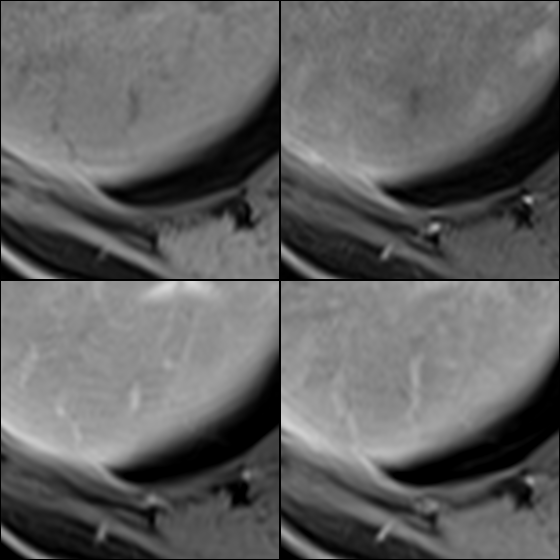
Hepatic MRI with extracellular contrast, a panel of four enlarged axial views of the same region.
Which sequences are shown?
Tiles from left to right. Upper row: pre-contrast T1; arterial phase. Lower row: portal venous phase; delayed phase.
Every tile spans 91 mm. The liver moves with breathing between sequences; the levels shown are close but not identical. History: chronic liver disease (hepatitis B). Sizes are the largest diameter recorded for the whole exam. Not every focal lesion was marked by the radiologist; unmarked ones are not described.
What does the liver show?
No hepatocellular carcinoma was diagnosed in this patient.